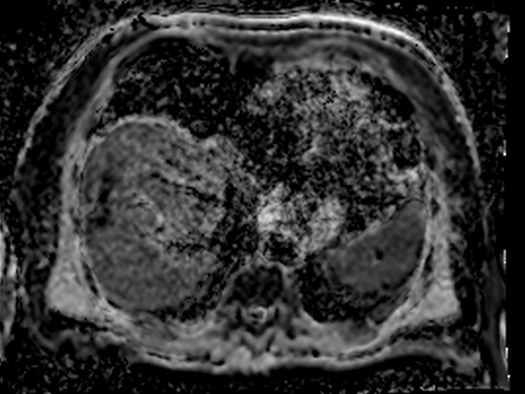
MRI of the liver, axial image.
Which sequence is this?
ADC map.
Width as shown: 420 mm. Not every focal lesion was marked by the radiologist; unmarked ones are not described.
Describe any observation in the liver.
No hepatocellular carcinoma was diagnosed in this patient. No cirrhosis was recorded.